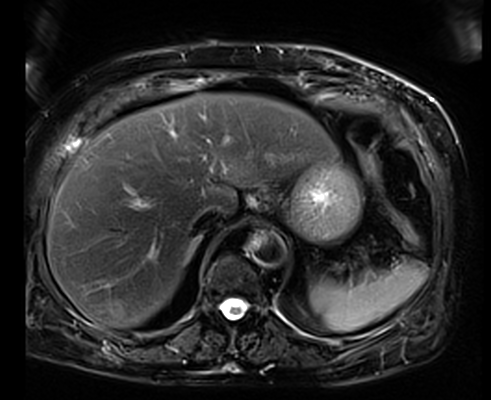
Liver MRI, axial slice.
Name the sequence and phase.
T2 fat-sat.
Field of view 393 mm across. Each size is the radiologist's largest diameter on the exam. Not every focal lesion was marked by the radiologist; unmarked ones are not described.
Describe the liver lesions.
This image shows a 16 mm segment 7 lesion. It has high signal on T2.
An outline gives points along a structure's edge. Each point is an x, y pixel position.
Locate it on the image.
Outline of the lesion: 116,300 118,300 123,306 123,316 121,318 113,318 111,316 111,304.